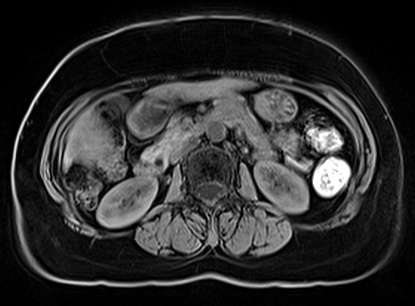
MRI abdomen, liver protocol, axial image.
Fat-suppressed T1 before contrast.
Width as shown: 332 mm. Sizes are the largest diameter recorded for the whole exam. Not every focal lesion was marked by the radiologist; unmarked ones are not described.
FINDINGS: There is a 4.7 cm observation in segment 5. It has nearly the same signal as the liver on pre-contrast T1. This slice passes off its center.
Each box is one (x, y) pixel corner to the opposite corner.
Position of the observation: (77, 131) to (111, 157).
Impression: On the whole exam it was read as LR-5 (definitely HCC). Biopsy: well differentiated hepatocellular carcinoma.